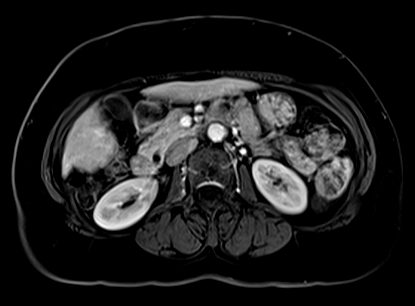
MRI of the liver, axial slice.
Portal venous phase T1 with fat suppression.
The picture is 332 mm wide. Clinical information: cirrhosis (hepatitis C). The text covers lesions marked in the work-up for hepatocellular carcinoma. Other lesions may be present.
FINDINGS: A lesion of 4.7 cm in segment 5 is seen. It is about isointense to the liver in the portal venous phase. The radiologist also recorded an enhancing capsule in the portal venous phase. Washout in the portal venous phase was recorded for this lesion and is subtle at most on this image.
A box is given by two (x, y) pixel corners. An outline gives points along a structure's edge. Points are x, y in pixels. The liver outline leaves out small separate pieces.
Position of the lesion: (71, 129)-(113, 168).
Impression: Reading of the full exam: LI-RADS LR-5. Biopsy showed well differentiated hepatocellular carcinoma.
The outline of the liver runs through (92, 105) (100, 105) (103, 111) (111, 119) (116, 129) (116, 151) (113, 158) (98, 171) (86, 172) (76, 169) (67, 174) (62, 170) (61, 165) (62, 135) (71, 120) (84, 108). Another part of it: (207, 80) (247, 80) (251, 81) (254, 86) (248, 89) (231, 90) (198, 99) (182, 99) (172, 98) (165, 95) (151, 95) (147, 90) (148, 88) (157, 85).